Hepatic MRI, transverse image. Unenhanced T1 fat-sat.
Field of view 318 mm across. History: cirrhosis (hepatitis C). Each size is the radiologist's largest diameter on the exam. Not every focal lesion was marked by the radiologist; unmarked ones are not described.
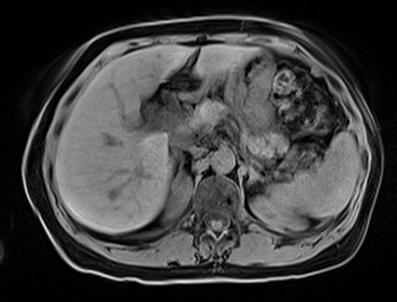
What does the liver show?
A nodule of 14 mm in segment 6 is seen. It is darker than the liver on pre-contrast T1.
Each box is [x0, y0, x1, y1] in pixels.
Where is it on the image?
The nodule lies within [106, 188, 119, 202].